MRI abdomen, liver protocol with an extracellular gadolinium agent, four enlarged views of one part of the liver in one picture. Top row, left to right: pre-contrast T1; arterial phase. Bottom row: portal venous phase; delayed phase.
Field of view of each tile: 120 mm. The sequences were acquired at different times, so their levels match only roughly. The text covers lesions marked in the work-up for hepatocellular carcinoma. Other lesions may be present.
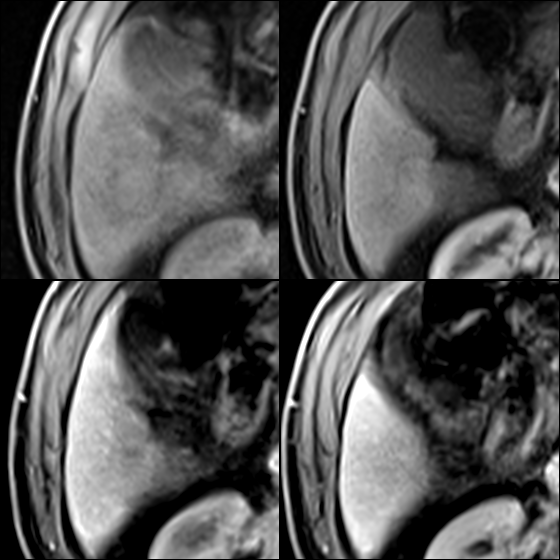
Reading: A lesion of 30 mm in segment 5 is seen. It has nearly the same signal as the liver on pre-contrast T1. It has nearly the same signal as the liver in the arterial phase. It washes out in the delayed phase and shows no capsule. The radiologist also recorded arterial phase hyperenhancement, which is hard to see on these views. It is cut away from its widest part on these views.
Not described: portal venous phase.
Impression: 30 mm lesion in segment 5. Major LI-RADS features recorded: arterial phase hyperenhancement and washout. LR-5, definitely HCC. HCC by imaging criteria.